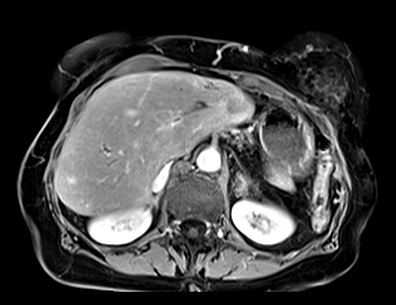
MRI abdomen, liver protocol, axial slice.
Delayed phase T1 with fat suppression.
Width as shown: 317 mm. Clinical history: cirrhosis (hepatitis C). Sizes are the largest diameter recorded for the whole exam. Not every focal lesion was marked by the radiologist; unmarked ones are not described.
- Findings: This image shows a 32 mm lesion in the liver. It is partly darker than the liver in the delayed phase (subtle washout) and is bordered by an enhancing capsule.
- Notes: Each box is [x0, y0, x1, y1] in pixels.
- Position: Position of the lesion: [222, 95, 254, 119].